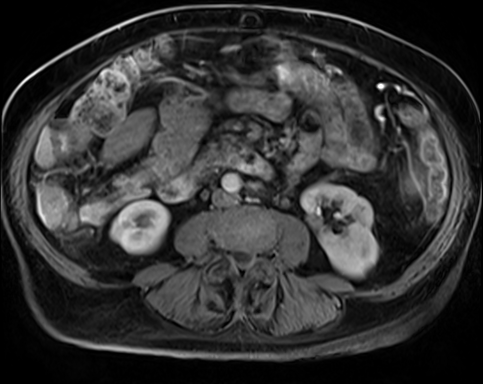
MRI abdomen, liver protocol, axial image.
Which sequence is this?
T1 fat-sat after contrast, arterial phase.
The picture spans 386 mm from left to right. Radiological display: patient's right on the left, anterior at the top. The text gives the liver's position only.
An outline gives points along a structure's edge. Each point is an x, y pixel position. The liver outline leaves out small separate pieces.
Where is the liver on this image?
The liver's border passes through (140, 113) (148, 113) (151, 116) (150, 123) (142, 140) (132, 150) (114, 159) (104, 158) (108, 143) (114, 133) (128, 120).